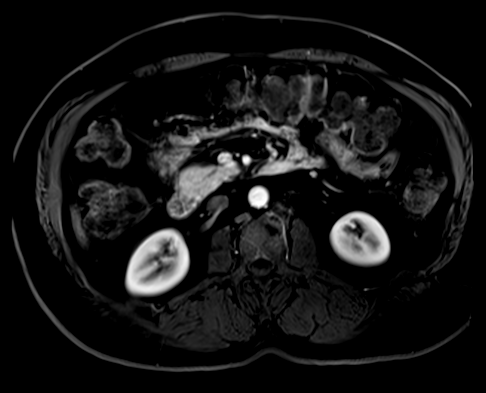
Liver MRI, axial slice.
Fat-suppressed T1, portal venous phase.
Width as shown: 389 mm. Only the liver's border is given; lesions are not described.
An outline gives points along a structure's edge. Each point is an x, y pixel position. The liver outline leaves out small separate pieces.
The outline of the liver runs through 69,208 73,208 76,213 76,220 83,236 83,244 78,240 72,228 71,217 68,211.